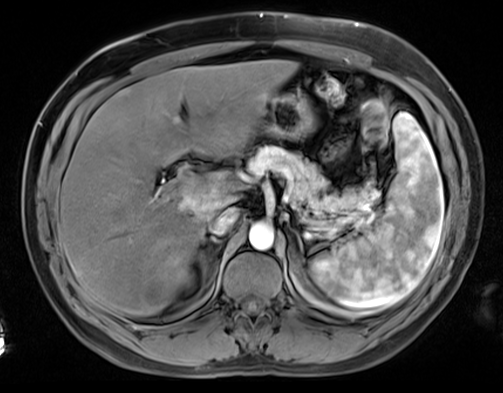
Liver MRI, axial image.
T1 fat-sat after contrast, arterial phase.
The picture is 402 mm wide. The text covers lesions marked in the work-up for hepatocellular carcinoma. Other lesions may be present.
Reading: 70 mm segment I lesion. It is hyperenhancing in the arterial phase.
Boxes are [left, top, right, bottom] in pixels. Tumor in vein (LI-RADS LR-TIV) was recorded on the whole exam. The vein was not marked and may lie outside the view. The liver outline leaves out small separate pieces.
Conclusion: Recorded diagnosis: HCC.
The liver lies within [62, 61, 296, 314].